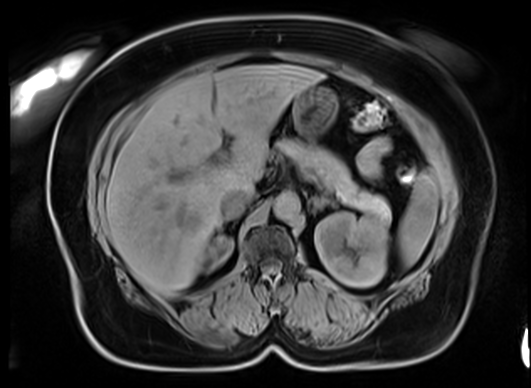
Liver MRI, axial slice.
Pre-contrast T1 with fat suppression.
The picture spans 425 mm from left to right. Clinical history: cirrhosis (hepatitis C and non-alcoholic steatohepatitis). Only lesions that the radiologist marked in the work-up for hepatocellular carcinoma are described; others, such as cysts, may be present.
Reading: A lesion of 30 mm in segment VII is seen. It has low signal on pre-contrast T1. It is cut away from its widest part here.
IMPRESSION: With all sequences, the radiologist's category is LI-RADS category LR-5 (definitely HCC). Biopsy showed well differentiated hepatocellular carcinoma.